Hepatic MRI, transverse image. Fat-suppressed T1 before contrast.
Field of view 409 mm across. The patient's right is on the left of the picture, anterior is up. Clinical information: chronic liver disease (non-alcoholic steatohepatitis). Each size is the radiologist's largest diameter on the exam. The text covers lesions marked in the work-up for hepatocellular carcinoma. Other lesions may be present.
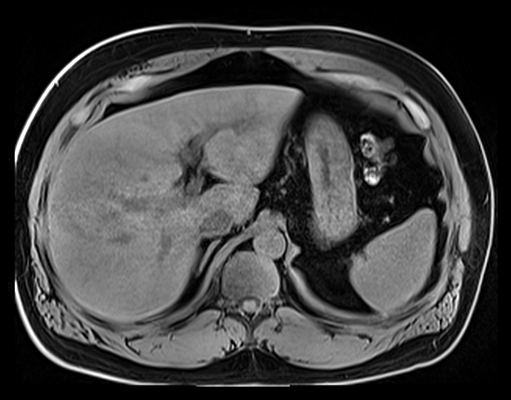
No hepatocellular carcinoma was diagnosed in this patient.